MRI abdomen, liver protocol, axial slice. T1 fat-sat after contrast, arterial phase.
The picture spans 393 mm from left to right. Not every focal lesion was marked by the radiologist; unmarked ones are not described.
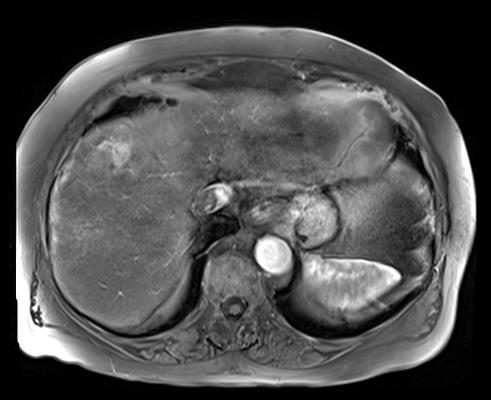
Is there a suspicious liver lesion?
57 mm segment 8 lesion. It is hyperenhancing in the arterial phase.
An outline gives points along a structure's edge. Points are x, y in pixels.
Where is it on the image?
The outline of the lesion runs through 120,126 125,126 131,135 134,157 139,167 135,178 129,171 103,177 95,174 90,167 92,153.
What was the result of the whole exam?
Reading of the full exam: LR-5 (definitely HCC). Diagnosed as hepatocellular carcinoma on imaging.